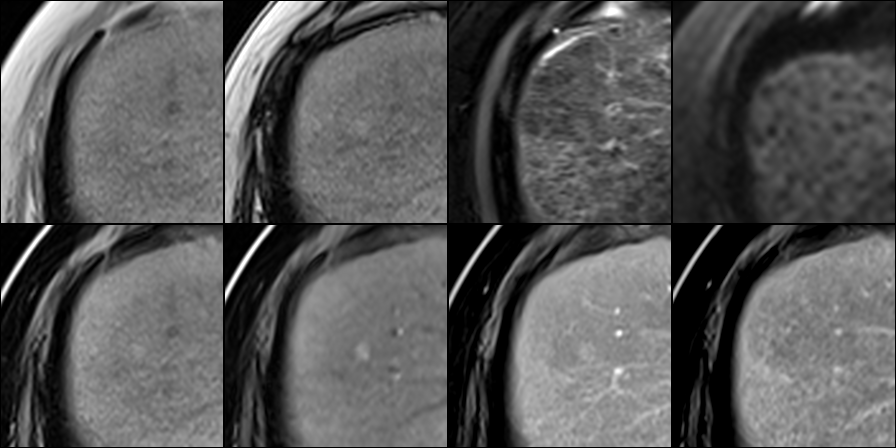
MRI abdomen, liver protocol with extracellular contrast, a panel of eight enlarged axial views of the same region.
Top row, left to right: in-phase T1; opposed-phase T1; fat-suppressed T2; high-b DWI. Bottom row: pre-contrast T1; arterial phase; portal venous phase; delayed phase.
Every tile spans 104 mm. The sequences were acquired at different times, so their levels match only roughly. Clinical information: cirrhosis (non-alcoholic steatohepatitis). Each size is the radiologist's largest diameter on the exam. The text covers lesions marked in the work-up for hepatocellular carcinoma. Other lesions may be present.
A lesion of 9 mm in segment VIII is seen. It has high signal on pre-contrast T1. It shows arterial phase hyperenhancement. It does not wash out in the portal venous phase and has no enhancing capsule. It has no correlate on T2, on high b-value diffusion or in the delayed phase.
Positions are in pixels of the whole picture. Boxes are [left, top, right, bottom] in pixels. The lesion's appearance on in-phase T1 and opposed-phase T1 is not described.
Position of the lesion on the portal venous phase tile: [579, 343, 595, 360]. On the pre-contrast T1 tile, the lesion lies within [133, 347, 144, 358]. Major features: arterial phase hyperenhancement. LR-3, intermediate probability of malignancy. The radiologist's working diagnosis was a dysplastic nodule.